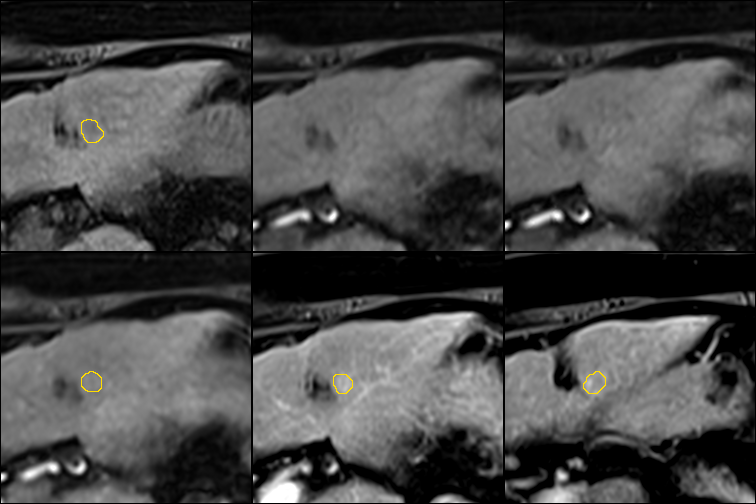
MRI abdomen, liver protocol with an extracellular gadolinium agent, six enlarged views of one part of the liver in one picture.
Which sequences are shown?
Top row, left to right: pre-contrast T1; first of three arterial acquisitions; second of three arterial acquisitions. Bottom row: third of three arterial acquisitions; portal venous phase; delayed phase.
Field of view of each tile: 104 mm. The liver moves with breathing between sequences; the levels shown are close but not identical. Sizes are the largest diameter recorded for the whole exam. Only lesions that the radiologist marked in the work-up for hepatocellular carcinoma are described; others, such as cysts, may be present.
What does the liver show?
There is a 10 mm observation in segment III. It is hypointense on pre-contrast T1. It shows faint arterial phase hyperenhancement. It is brighter than the liver in the portal venous phase. It is about isointense to the liver in the delayed phase and has an enhancing capsule. The radiologist also recorded washout, which is at most subtle on these views.
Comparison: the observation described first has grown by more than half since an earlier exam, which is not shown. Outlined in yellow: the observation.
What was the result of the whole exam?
Observation of 10 mm in segment III. Major LI-RADS features recorded: arterial phase hyperenhancement, washout, an enhancing capsule and threshold growth. LI-RADS LR-5. Diagnosed as hepatocellular carcinoma on imaging.